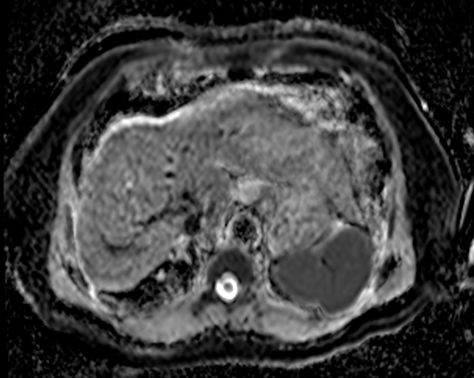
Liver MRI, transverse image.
Apparent diffusion coefficient map.
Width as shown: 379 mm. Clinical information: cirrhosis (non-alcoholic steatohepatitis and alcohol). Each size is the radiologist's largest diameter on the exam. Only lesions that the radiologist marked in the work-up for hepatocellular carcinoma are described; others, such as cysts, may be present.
63 mm observation in segments 5, 6, 7 and 8. It is visible on the ADC map. It is cut away from its widest part here.
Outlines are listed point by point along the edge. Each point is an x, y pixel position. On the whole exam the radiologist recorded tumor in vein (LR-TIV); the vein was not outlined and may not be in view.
Outline of the observation: 88,199 93,201 93,218 95,220 96,227 101,232 100,242 92,247 85,245 77,237 77,224 80,217 80,207. Biopsy showed hepatocellular carcinoma.